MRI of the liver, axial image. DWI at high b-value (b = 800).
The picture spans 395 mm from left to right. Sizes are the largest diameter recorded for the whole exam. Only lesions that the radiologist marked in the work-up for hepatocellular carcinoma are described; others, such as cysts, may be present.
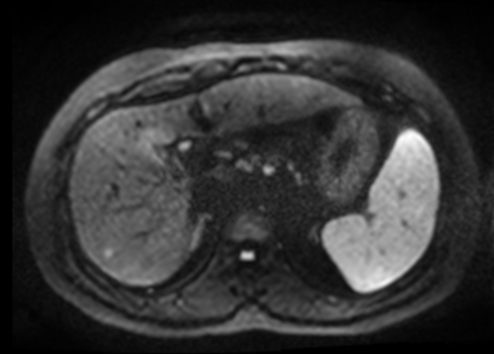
Description: 6 mm nodule in segment VI. It has high signal on high b-value diffusion.
IMPRESSION: On the whole exam it was read as LR-4, probably HCC. Recorded as a presumed dysplastic nodule; not diagnosed as HCC.